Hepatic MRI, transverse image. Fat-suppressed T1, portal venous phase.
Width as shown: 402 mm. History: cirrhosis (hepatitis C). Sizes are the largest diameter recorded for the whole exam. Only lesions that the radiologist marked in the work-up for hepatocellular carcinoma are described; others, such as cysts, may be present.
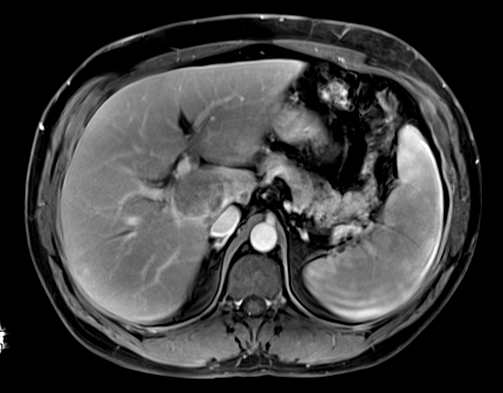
- Findings: This image shows a 19 mm segment 7 lesion. It has nearly the same signal as the liver in the portal venous phase and has an enhancing capsule. Washout in the portal venous phase was recorded for this lesion and is subtle at most on this image. A 70 mm segment 1 lesion is seen. It shows subtle washout in the portal venous phase and is bordered by an enhancing capsule.
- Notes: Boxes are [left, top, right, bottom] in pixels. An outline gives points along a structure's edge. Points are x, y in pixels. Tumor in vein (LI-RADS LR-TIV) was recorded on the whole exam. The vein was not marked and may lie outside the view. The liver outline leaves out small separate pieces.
- Position: Bounding box of the lesion in segment 7: [76, 266, 85, 283]. Bounding box of the lesion in segment 1: [173, 157, 248, 220].
- Impression: Whole exam. The lesion in segment 7: LR-5, biopsy-proven HCC. The lesion in segment 1: recorded as HCC.
Liver outline: 244,62 296,62 301,64 300,69 273,99 256,125 245,154 238,159 221,159 212,156 207,151 205,141 187,107 180,104 174,110 174,125 183,145 174,153 161,174 145,178 155,188 174,185 179,180 178,178 189,169 189,163 195,163 202,170 205,168 224,168 231,171 248,172 254,181 254,185 248,193 247,201 238,200 225,206 208,223 205,229 205,247 201,253 198,266 170,312 154,321 132,321 101,307 85,293 77,279 76,272 71,266 66,251 62,226 65,184 73,160 87,130 100,109 120,93 141,82 178,70.